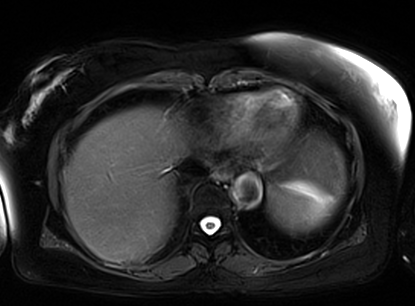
MRI of the liver, axial image.
Fat-suppressed T2.
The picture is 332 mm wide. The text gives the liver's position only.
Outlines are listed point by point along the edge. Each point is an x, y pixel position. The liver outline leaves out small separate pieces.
The outline of the liver runs through (136, 110) (156, 110) (164, 112) (174, 117) (182, 124) (186, 124) (189, 127) (190, 148) (175, 163) (169, 172) (171, 178) (175, 182) (175, 192) (174, 199) (172, 201) (171, 214) (163, 236) (149, 253) (140, 259) (128, 260) (107, 256) (90, 245) (80, 235) (76, 224) (68, 211) (67, 173) (68, 164) (74, 148) (79, 139) (86, 132) (108, 118). Another part of it: (319, 130) (332, 139) (337, 149) (340, 157) (341, 168) (343, 170) (343, 190) (341, 192) (326, 190) (320, 184) (305, 177) (298, 177) (293, 180) (276, 180) (275, 177) (280, 172) (280, 169) (289, 161) (297, 150) (304, 145) (307, 139).